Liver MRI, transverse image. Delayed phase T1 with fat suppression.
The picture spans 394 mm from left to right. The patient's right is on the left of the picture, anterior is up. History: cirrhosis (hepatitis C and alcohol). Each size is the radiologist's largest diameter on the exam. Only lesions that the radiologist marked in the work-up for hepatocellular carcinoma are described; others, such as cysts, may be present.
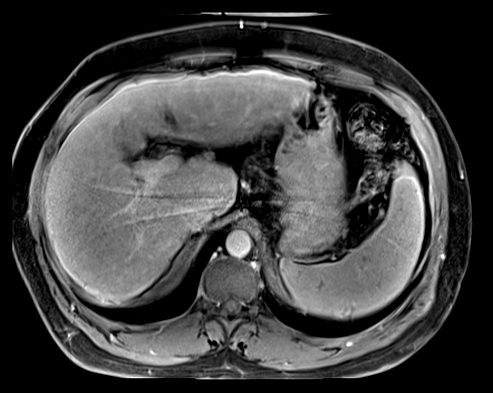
FINDINGS: Observation in segment VIII. It shows subtle washout in the delayed phase. It is cut away from its widest part here. The radiologist also recorded an enhancing capsule in the delayed phase.